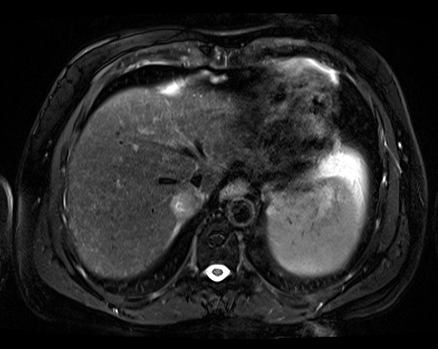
MRI of the liver, transverse image.
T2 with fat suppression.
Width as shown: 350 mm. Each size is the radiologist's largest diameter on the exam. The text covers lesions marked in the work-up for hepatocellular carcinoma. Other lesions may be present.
- Findings: There is a 32 mm mass in segment 7. It has high signal on T2.
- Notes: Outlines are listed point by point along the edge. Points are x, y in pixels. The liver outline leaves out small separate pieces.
The liver's border passes through (137, 89) (152, 91) (161, 97) (178, 102) (187, 102) (192, 100) (205, 102) (225, 111) (252, 127) (252, 134) (244, 144) (234, 152) (224, 167) (204, 176) (204, 190) (201, 200) (190, 214) (179, 224) (165, 245) (149, 261) (132, 271) (112, 273) (101, 270) (89, 262) (80, 248) (74, 234) (70, 200) (73, 162) (74, 156) (80, 148) (86, 131) (101, 109) (112, 99).